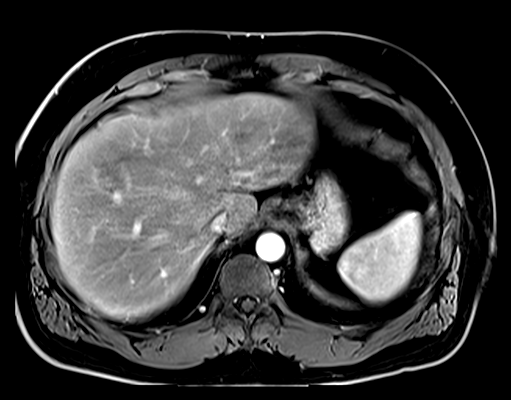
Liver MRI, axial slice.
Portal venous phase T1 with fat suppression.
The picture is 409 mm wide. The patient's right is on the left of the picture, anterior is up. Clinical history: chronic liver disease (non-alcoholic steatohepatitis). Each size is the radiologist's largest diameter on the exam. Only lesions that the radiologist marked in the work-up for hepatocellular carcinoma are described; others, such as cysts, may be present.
Conclusion: No hepatocellular carcinoma was diagnosed in this patient.
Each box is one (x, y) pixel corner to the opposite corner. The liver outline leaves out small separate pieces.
Bounding box of the liver: (54, 95) to (312, 315).